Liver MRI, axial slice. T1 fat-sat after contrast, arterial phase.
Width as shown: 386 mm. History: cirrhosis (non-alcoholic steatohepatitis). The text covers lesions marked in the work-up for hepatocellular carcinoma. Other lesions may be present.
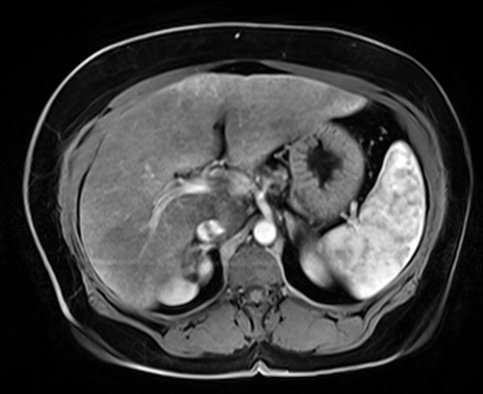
No hepatocellular carcinoma was diagnosed in this patient.